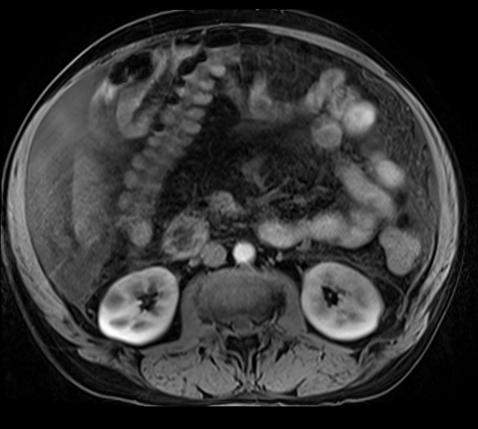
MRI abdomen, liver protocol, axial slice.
Arterial phase T1 with fat suppression.
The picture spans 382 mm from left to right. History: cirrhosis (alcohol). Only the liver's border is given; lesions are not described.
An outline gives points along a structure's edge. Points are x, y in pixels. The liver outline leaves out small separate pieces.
The outline of the liver runs through 82,158 87,161 98,185 100,194 100,202 90,214 83,234 77,199 77,163.